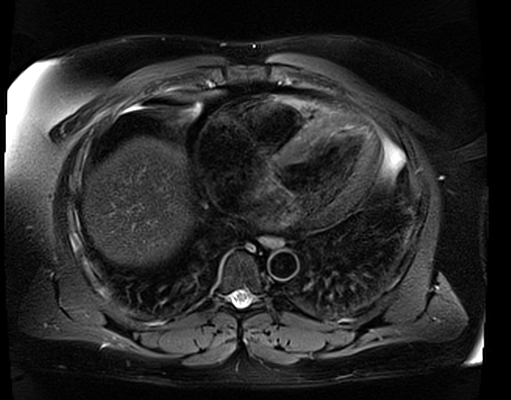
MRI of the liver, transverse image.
Fat-suppressed T2.
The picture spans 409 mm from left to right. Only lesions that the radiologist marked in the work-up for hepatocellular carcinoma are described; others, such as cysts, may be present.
Conclusion: This patient had no HCC. Chronic liver disease without cirrhosis.
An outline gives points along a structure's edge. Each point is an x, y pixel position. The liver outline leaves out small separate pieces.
The outline of the liver runs through 137,140 153,140 161,143 175,152 186,163 189,176 191,178 192,196 194,198 194,217 188,231 171,251 156,261 148,264 134,265 128,262 123,262 112,256 97,241 95,235 90,229 84,201 89,187 89,180 94,172 106,160 113,157 133,141.